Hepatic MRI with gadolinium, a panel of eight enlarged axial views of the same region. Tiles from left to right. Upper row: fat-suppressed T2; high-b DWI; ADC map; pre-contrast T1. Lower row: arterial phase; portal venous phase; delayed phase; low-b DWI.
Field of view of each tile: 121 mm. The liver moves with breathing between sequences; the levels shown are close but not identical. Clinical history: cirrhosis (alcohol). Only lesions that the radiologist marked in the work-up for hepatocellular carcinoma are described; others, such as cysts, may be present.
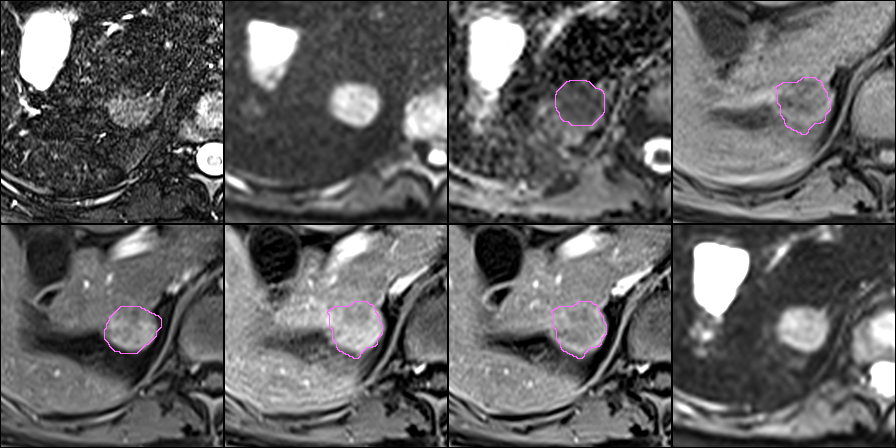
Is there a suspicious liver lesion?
This image shows a lesion of 3.5 cm in segment 7. It is bright on the ADC map. It is hypointense on pre-contrast T1. It enhances more than the liver in the arterial phase. It is brighter than the liver in the portal venous phase. It is about isointense to the liver in the delayed phase and has an enhancing capsule. The radiologist also recorded washout, which is at most subtle on these views. It is cut away from its widest part on these views.
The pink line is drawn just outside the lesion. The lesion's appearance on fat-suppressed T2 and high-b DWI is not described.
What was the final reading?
3.5 cm lesion in segment 7. Major LI-RADS features recorded: arterial phase hyperenhancement, washout and an enhancing capsule. Also recorded: fat in the lesion. LR-5 (definitely HCC). Biopsy showed well differentiated hepatocellular carcinoma.